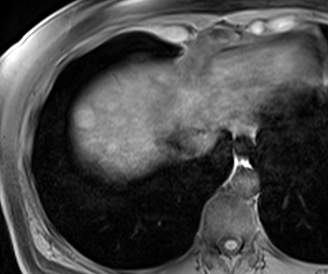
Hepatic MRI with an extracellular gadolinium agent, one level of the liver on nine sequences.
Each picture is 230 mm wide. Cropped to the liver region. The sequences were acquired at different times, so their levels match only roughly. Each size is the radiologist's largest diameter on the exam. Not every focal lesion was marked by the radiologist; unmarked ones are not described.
Image 1: Fat-suppressed T1 before contrast. A lesion of 16 mm in segment 8 is slightly brighter than the liver on pre-contrast T1.
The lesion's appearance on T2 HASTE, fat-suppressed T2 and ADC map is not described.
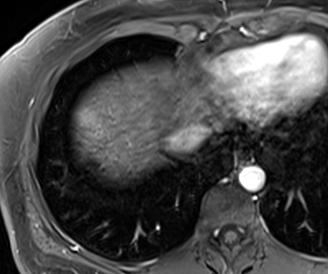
Image 2: T1 fat-sat after contrast, arterial phase. The lesion is brighter than the liver in the arterial phase.
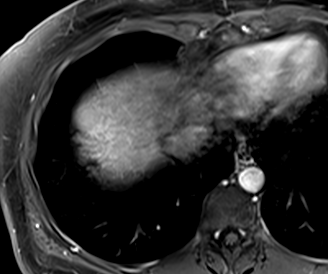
Image 3: Fat-suppressed T1, portal venous phase. The lesion has no correlate in the portal venous phase.
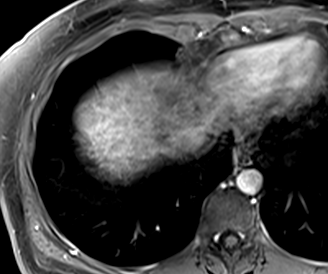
Image 4: Fat-suppressed T1, delayed phase. The lesion shows washout in the delayed phase and shows no capsule.
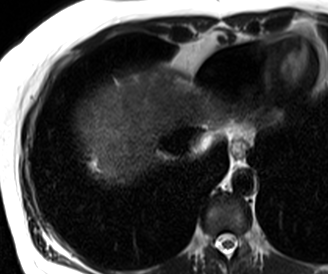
Image 5: T2 HASTE.
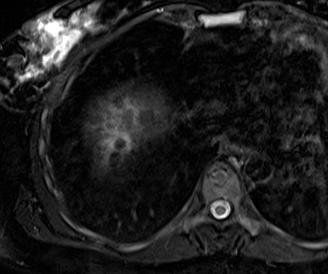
Image 6: T2 fat-sat.
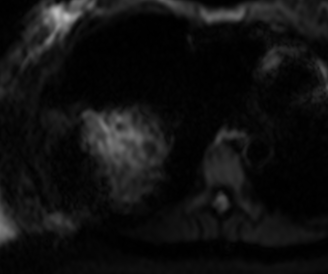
Image 7: Diffusion-weighted, low b-value (b = 50).
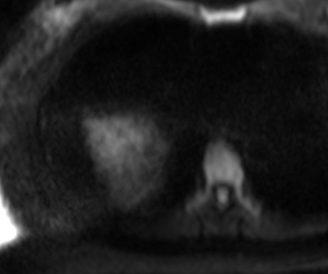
Image 8: DWI at high b-value (b = 600 s/mm²). The lesion cannot be told from the liver on high b-value diffusion.
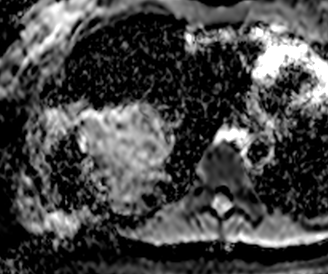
Image 9: ADC map.
LI-RADS category LR-5 (definitely HCC). HCC by imaging criteria.